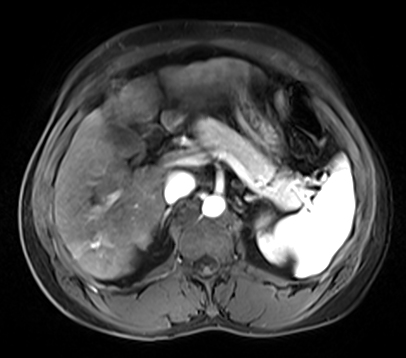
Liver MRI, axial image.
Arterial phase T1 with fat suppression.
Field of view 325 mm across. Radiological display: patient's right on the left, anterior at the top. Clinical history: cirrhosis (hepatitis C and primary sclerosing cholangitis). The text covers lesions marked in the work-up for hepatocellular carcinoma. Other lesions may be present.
This patient had no HCC.